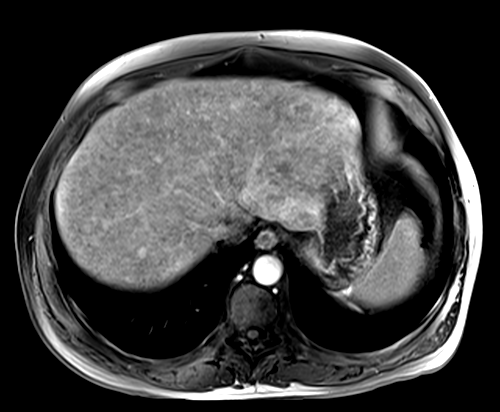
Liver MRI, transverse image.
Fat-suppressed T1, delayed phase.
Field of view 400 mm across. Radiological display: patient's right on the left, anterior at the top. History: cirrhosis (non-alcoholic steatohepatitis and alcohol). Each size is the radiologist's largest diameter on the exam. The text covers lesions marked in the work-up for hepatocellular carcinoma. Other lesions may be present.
Description: Lesion of 28 mm in segment 2. It is darker than the liver in the delayed phase (washout). An enhancing capsule in the delayed phase was recorded for this lesion.
Conclusion: Reading of the full exam: LR-5 (definitely HCC). HCC by imaging criteria.